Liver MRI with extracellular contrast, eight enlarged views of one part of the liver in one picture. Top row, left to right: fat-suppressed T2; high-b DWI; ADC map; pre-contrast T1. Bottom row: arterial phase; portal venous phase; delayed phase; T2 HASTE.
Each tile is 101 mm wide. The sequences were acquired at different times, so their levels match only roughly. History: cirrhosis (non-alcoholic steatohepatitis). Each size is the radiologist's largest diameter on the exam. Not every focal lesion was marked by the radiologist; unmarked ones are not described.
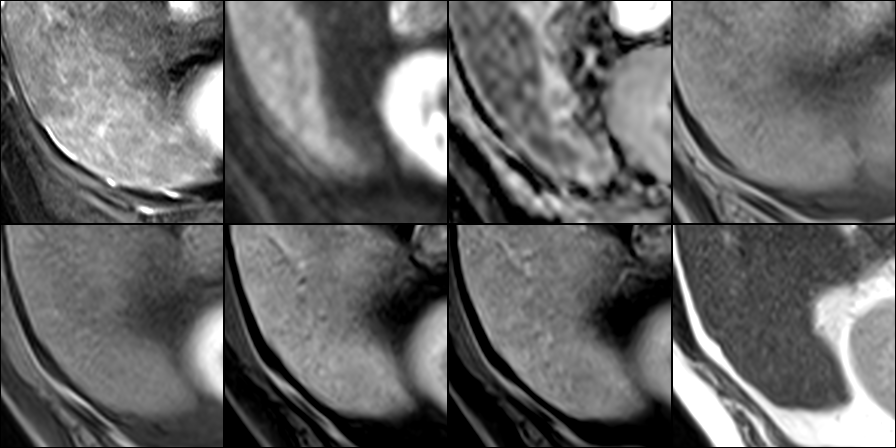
No hepatocellular carcinoma was diagnosed in this patient.